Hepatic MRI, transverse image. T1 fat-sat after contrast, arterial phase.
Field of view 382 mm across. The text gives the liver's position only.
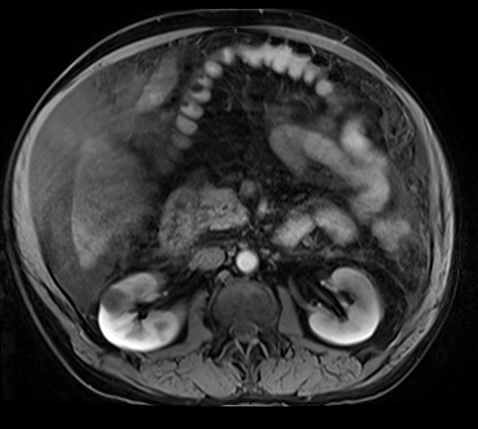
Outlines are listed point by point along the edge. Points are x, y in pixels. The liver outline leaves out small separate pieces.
The outline of the liver runs through 98,143 107,150 125,172 132,192 132,211 129,216 103,240 95,251 90,262 86,263 82,257 77,238 80,176 89,147.